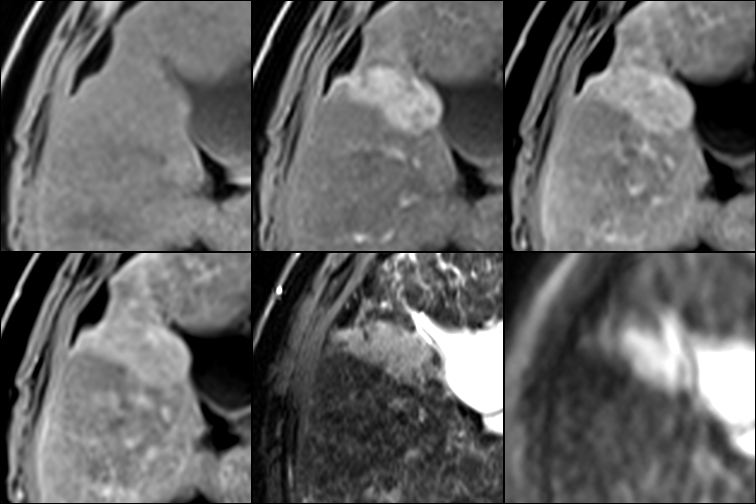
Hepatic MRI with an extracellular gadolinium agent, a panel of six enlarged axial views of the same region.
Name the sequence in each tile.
Tiles from left to right. Upper row: pre-contrast T1; arterial phase; portal venous phase. Lower row: delayed phase; fat-suppressed T2; high-b DWI.
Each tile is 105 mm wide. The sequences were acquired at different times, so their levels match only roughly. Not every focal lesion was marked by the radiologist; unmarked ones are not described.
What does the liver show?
There is a 48 mm segment 5 lesion. It is hyperenhancing in the arterial phase. It is brighter than the liver in the portal venous phase. It is brighter than the liver in the delayed phase. It is brighter than the liver on T2. It is markedly hyperintense on high b-value diffusion. It cannot be told from the liver on pre-contrast T1. An enhancing capsule was recorded for this lesion. Washout was recorded for this lesion but is not obvious on these views.
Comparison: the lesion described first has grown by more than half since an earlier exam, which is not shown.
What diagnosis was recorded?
48 mm lesion in segment 5. LI-RADS LR-5. Biopsy: well differentiated hepatocellular carcinoma.